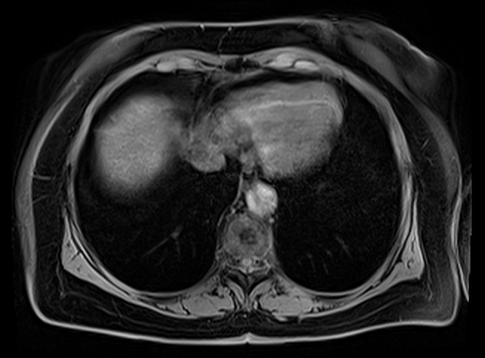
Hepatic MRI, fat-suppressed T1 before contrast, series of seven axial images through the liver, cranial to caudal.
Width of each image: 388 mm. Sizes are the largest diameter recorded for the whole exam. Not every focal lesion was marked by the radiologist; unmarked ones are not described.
1.
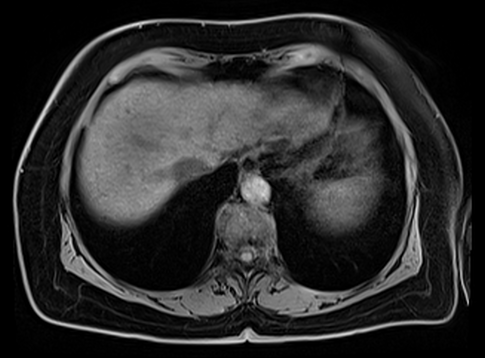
2.
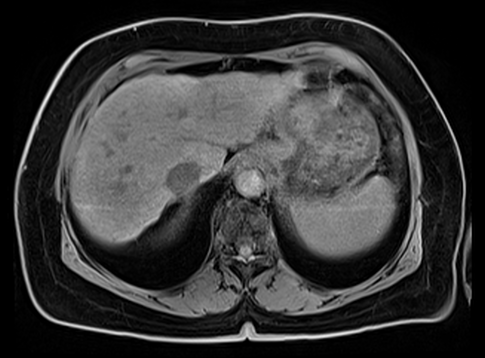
3. An observation of 1.6 cm in segment 4 is mildly hyperintense on pre-contrast T1.
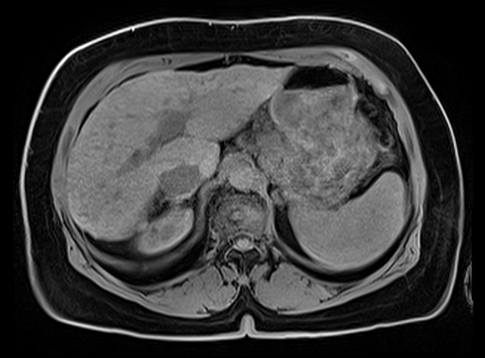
4.
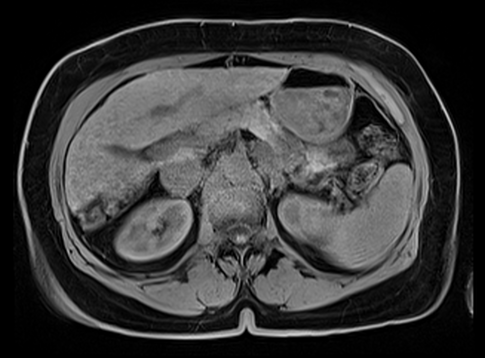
5.
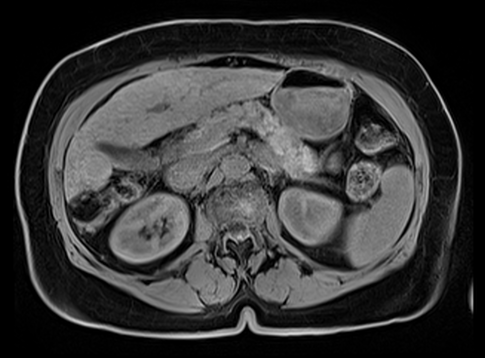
6. A 3.0 cm observation in segment 5 is about isointense to the liver on pre-contrast T1.
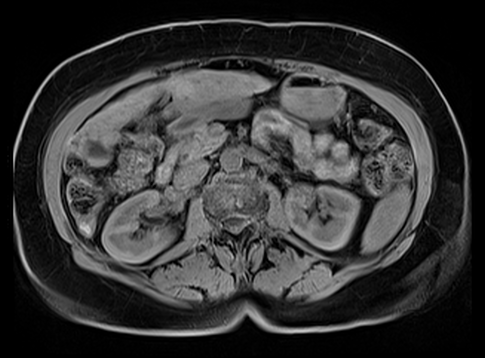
7.
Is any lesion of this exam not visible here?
The observation of 1.3 cm in segment 8 has no correlate on pre-contrast T1.
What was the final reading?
Three lesions marked on this exam: 1.3 cm segment 8 observation, LR-3, presumed dysplastic nodule; observation of 1.6 cm in segment 4, LR-3, presumed dysplastic nodule; observation of 3.0 cm in segment 5, LR-5, biopsy-proven HCC. Single tumor, early stage by the Barcelona criteria. Known cirrhosis. Background liver as recorded for the exam: moderate cirrhotic distortion, a nodular contour and varices as a sign of portal hypertension.